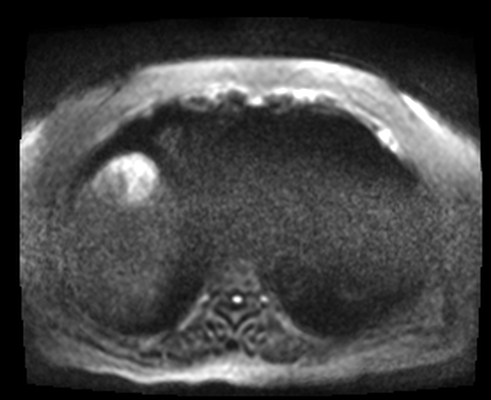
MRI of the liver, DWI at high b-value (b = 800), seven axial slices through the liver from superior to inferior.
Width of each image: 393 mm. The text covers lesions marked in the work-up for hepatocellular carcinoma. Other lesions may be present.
(1/7) A lesion of 57 mm in segment 8 has high signal on high b-value diffusion.
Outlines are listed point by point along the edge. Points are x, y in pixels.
Outline of the 57 mm lesion in segment 8: 133,152 146,155 155,163 157,168 155,186 144,199 128,206 115,207 103,204 94,196 91,182 107,164 113,162 121,155.
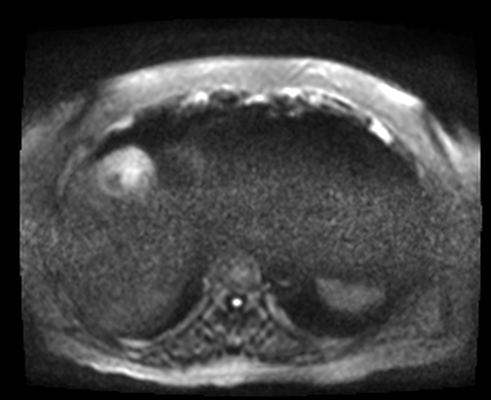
(2/7) The 57 mm lesion in segment 8 is seen again. Outline of the 57 mm lesion in segment 8: 128,146 139,148 146,155 155,173 155,186 146,197 118,199 106,192 101,186 99,175 100,161.
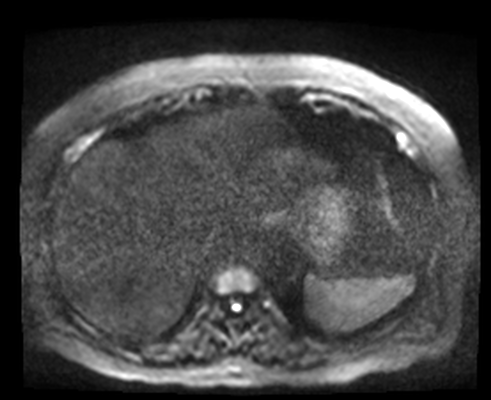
(3/7)
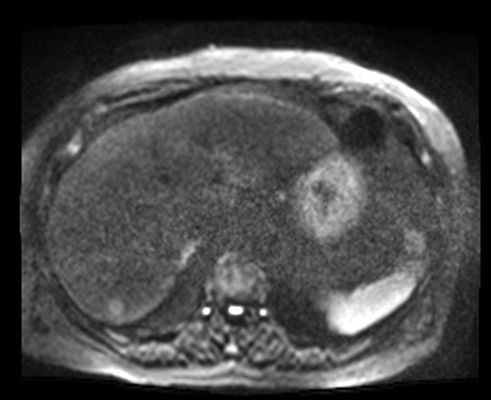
(4/7) A 16 mm lesion in segment 7 is hyperintense on high b-value diffusion. Outline of the lesion in segment 7: 112,299 119,299 121,302 123,312 118,316 110,310 110,301.
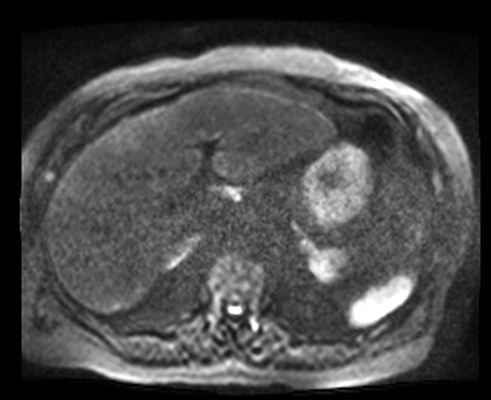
(5/7)
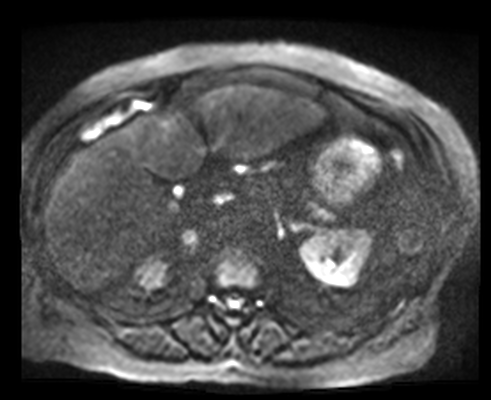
(6/7)
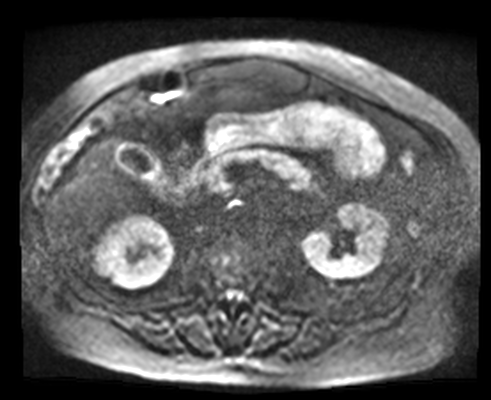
(7/7)
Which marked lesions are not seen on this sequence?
The 13 mm segment 8 lesion cannot be told from the liver on high b-value diffusion. The 12 mm segment 6 lesion is not visible on high b-value diffusion.
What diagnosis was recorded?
Four lesions marked on this exam: lesion of 12 mm in segment 6, LR-5, HCC by imaging; lesion of 16 mm in segment 7, LR-5, HCC by imaging; 13 mm segment 8 lesion, LR-5, HCC by imaging; 57 mm segment 8 lesion, LR-5, HCC by imaging. Multiple tumors, beyond early stage by the Barcelona criteria. Known cirrhosis. The radiologist recorded mild cirrhotic distortion.